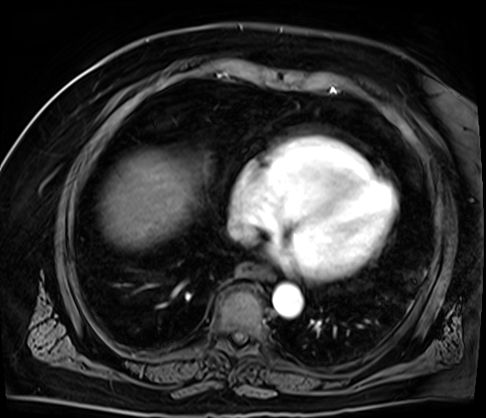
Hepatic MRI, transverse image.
Fat-suppressed T1, arterial phase.
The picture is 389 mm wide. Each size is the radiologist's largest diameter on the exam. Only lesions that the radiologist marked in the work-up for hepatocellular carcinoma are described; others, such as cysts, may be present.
This patient had no HCC. Chronic liver disease without cirrhosis.
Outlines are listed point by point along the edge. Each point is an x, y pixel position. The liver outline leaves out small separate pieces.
The outline of the liver runs through (187, 146) (198, 146) (209, 151) (211, 152) (213, 159) (211, 180) (193, 213) (180, 228) (159, 241) (136, 252) (121, 252) (107, 240) (103, 230) (100, 203) (105, 185) (120, 164) (138, 152) (148, 149) (172, 149).